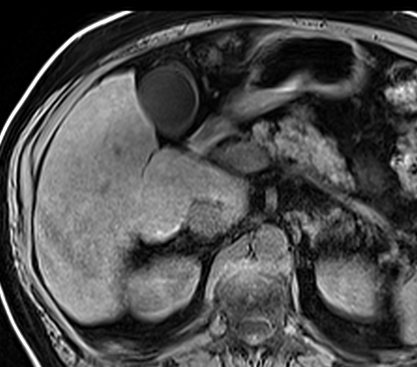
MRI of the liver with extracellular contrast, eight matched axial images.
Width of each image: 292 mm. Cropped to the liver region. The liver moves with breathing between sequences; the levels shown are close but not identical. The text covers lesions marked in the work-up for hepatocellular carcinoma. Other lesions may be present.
1. Fat-suppressed T1 before contrast. The 12 mm lesion in segment 6 has no correlate on pre-contrast T1.
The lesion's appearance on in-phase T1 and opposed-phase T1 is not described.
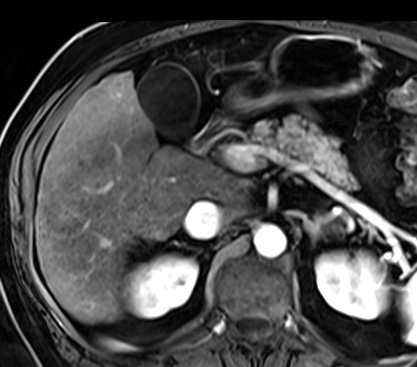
2. T1 fat-sat after contrast, arterial phase. The lesion enhances more than the liver in the arterial phase.
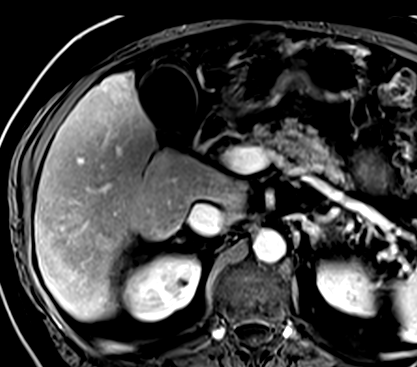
3. T1 fat-sat after contrast, portal venous phase. The lesion is about isointense to the liver in the portal venous phase and shows no capsule.
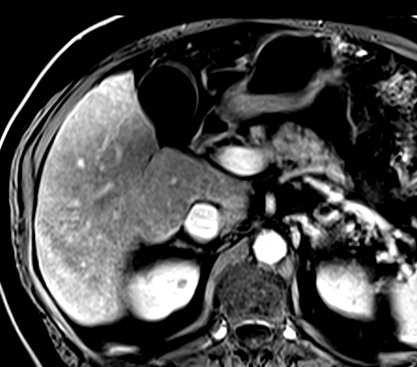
4. Fat-suppressed T1, delayed phase. The lesion is about isointense to the liver in the delayed phase.
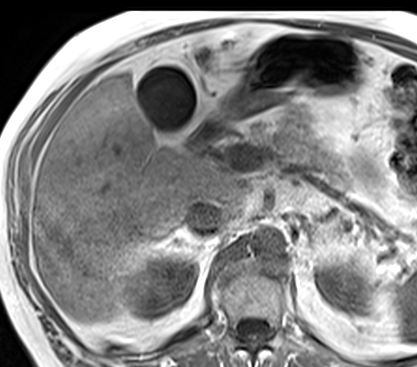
5. T1 in-phase.
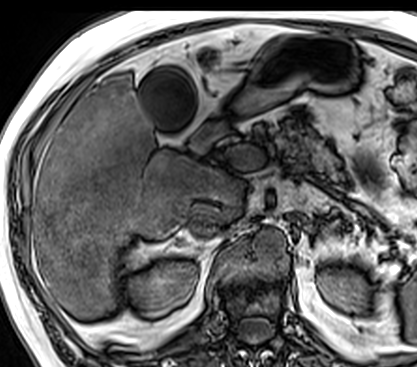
6. T1 out-of-phase.
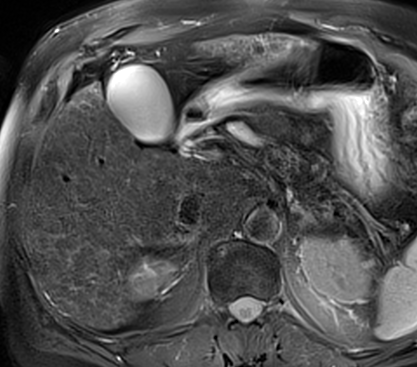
7. Fat-suppressed T2. The lesion is slightly brighter than the liver on T2.
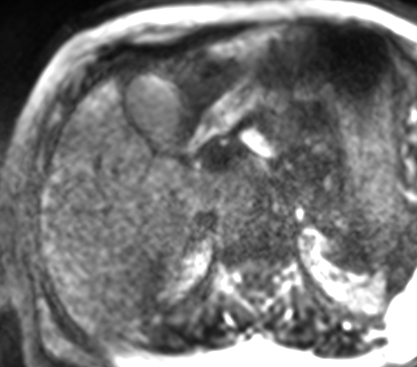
8. Diffusion-weighted, high b-value, b800. The lesion is not visible on high b-value diffusion.
The radiologist also recorded washout, which is at most subtle on these images. LI-RADS category LR-5 (definitely HCC). Diagnosed as hepatocellular carcinoma on imaging.